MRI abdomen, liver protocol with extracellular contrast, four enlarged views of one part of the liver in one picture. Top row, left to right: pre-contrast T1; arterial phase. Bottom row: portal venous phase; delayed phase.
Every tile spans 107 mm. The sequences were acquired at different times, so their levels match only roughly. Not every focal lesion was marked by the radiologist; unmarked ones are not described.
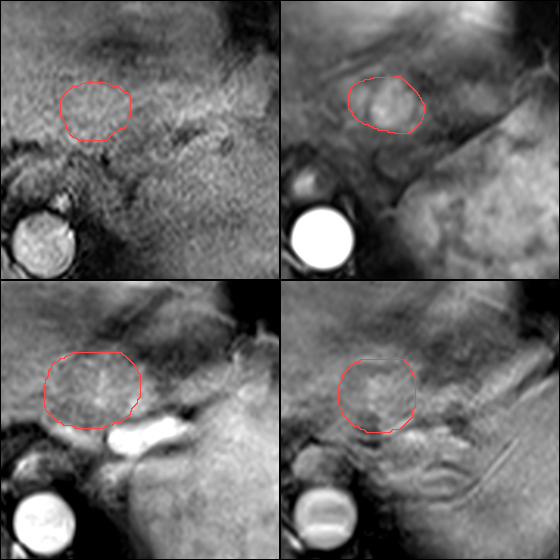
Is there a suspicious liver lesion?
This image shows a 3.7 cm segment 2 lesion. It is about isointense to the liver on pre-contrast T1. It enhances more than the liver in the arterial phase. It has nearly the same signal as the liver in the portal venous phase and has no enhancing capsule. It is about isointense to the liver in the delayed phase. The radiologist also recorded washout, which is at most subtle on these views.
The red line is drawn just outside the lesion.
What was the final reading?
3.7 cm lesion in segment 2. LI-RADS LR-5. Diagnosed as hepatocellular carcinoma on imaging.